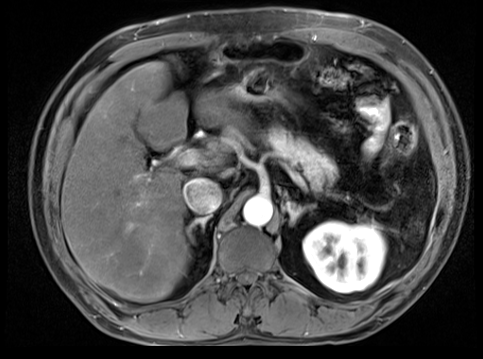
MRI of the liver, axial slice.
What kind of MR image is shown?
Fat-suppressed T1, arterial phase.
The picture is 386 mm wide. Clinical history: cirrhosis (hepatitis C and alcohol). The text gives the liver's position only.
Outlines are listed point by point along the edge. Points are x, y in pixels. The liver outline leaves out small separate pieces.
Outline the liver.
The liver's border passes through 158,64 161,67 164,67 167,72 167,82 163,87 162,97 165,99 176,97 182,100 184,106 184,134 179,140 171,142 165,146 158,147 148,142 142,135 137,124 137,109 130,119 130,125 135,135 144,146 139,157 142,168 147,173 167,171 175,172 181,176 176,185 176,193 181,202 183,216 180,221 180,231 186,239 187,251 185,261 173,286 162,296 154,299 141,299 110,288 94,277 82,261 71,241 69,231 65,223 65,208 68,184 71,171 75,163 76,152 90,119 101,103 119,83 142,67. A separate part of the liver in this plane: 205,96 221,101 230,110 246,117 252,123 252,129 250,131 244,130 229,124 216,123 205,119 201,115 197,106 200,99.